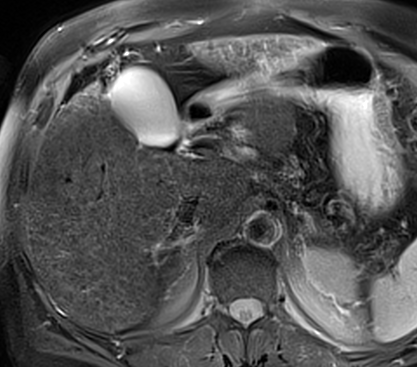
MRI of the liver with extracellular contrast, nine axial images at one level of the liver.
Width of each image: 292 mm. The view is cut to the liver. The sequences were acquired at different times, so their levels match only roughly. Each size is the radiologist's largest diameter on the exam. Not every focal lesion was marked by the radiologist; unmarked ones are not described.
Image 1: T2 with fat suppression. A 12 mm segment III nodule is slightly brighter than the liver on T2.
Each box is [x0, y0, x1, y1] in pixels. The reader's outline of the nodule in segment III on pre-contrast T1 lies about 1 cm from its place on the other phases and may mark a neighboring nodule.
The nodule lies within [254, 52, 265, 61].
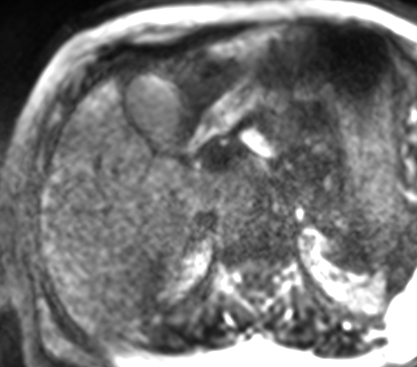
Image 2: Diffusion-weighted, high b-value, b800. The nodule is not visible on high b-value diffusion.
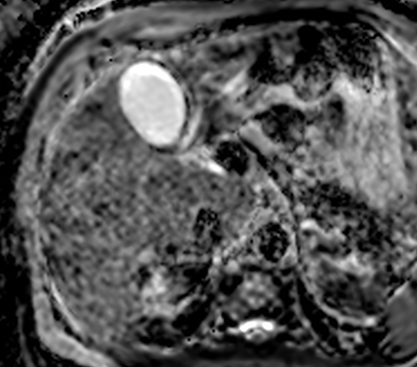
Image 3: Apparent diffusion coefficient map. The nodule cannot be told from the liver on the ADC map.
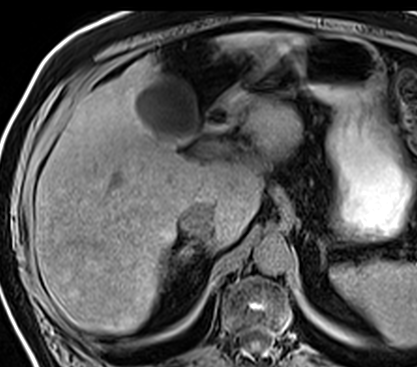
Image 4: Fat-suppressed T1 before contrast. The nodule is visible on pre-contrast T1. Bounding box of the nodule: [279, 43, 287, 53].
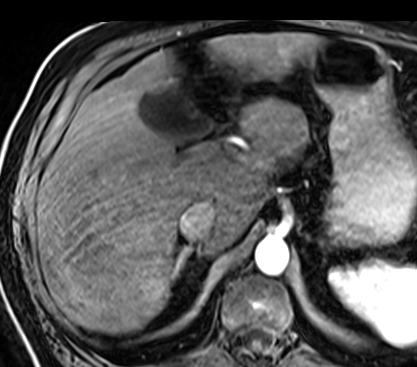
Image 5: First of three arterial acquisitions.
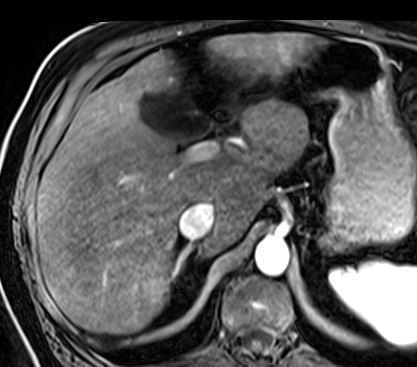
Image 6: Second of three arterial acquisitions.
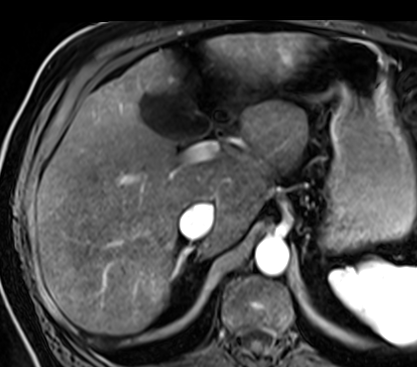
Image 7: Third of three arterial acquisitions. The nodule is hyperenhancing in the arterial phase. Bounding box of the nodule: [283, 53, 290, 64].
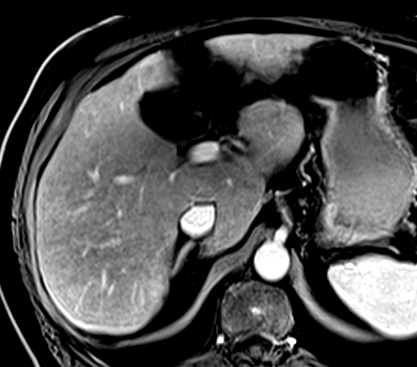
Image 8: T1 fat-sat after contrast, portal venous phase. The nodule shows washout in the portal venous phase and shows no capsule. The nodule lies within [281, 45, 287, 61].
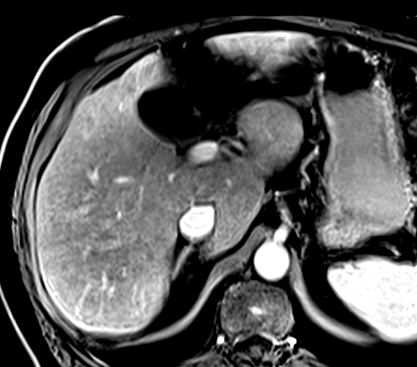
Image 9: Delayed phase T1 with fat suppression. The nodule is darker than the liver in the delayed phase (washout). Bounding box of the nodule: [279, 47, 287, 61].
There is no restricted diffusion. LI-RADS category LR-5 (definitely HCC). HCC by imaging criteria.